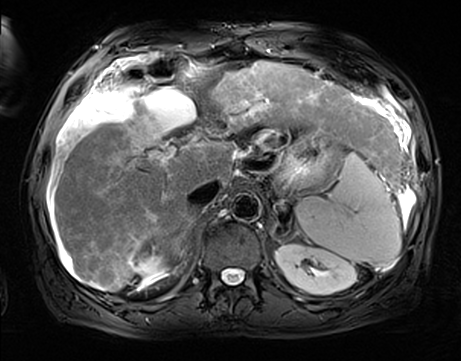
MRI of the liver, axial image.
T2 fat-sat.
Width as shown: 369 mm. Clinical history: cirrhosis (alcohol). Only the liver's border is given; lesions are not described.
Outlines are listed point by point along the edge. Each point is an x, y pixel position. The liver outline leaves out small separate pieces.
The outline of the liver runs through 143,115 151,117 159,131 159,135 154,142 140,151 142,157 150,163 168,163 174,159 182,149 202,149 204,147 219,147 226,144 231,144 233,146 233,155 230,160 229,170 227,172 224,185 216,178 213,178 191,191 184,198 184,202 191,207 195,207 195,213 173,232 163,233 140,242 128,256 128,262 131,269 129,278 120,285 111,288 98,277 87,276 77,269 76,259 73,252 68,247 60,225 60,217 56,210 56,201 64,180 68,161 81,144 101,128 117,128. A separate part of the liver in this plane: 260,59 271,64 291,65 298,68 319,80 324,85 328,85 330,88 346,97 349,97 376,117 382,118 386,121 390,125 398,146 399,187 394,186 379,166 362,152 308,125 304,125 302,123 283,125 257,116 247,120 236,129 231,126 223,114 225,105 218,99 214,98 213,94 227,73 242,73 247,71 253,68.